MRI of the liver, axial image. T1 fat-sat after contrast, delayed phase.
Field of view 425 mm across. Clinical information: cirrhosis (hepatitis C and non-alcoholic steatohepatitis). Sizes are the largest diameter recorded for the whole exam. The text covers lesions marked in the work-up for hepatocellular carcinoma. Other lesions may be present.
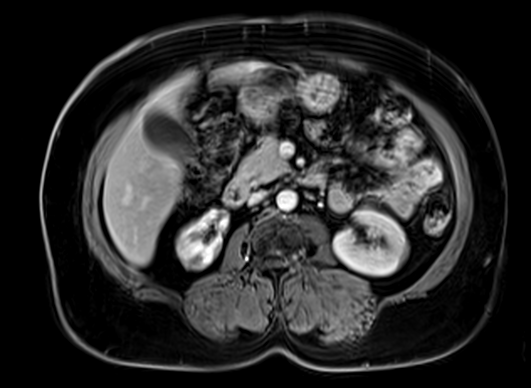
- Findings: This image shows an observation in segment V. It has nearly the same signal as the liver in the delayed phase.
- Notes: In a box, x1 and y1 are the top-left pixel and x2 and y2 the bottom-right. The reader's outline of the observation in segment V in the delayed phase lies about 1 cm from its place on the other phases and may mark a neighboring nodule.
- Position: Position of the observation: x1=166 y1=166 x2=179 y2=174.